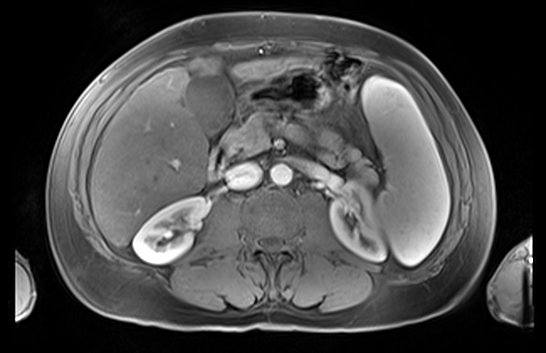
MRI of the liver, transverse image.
Fat-suppressed T1, arterial phase.
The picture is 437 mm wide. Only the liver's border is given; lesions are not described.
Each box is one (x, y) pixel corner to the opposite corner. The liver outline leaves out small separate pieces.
The liver lies within (92, 62) to (204, 246).